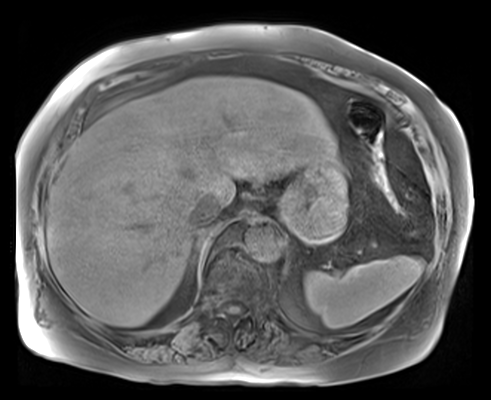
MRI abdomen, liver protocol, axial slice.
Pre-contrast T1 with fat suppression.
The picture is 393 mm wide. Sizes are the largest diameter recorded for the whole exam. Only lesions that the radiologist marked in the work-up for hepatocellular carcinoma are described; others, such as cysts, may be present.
Reading: A 1.2 cm segment VI lesion is seen. It is visible on pre-contrast T1. This slice passes off its center.
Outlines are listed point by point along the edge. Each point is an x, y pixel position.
Outline of the lesion: 178,249 181,249 181,255 176,254.
Impression: On the whole exam it was read as LR-5 (definitely HCC). Diagnosed as hepatocellular carcinoma on imaging.